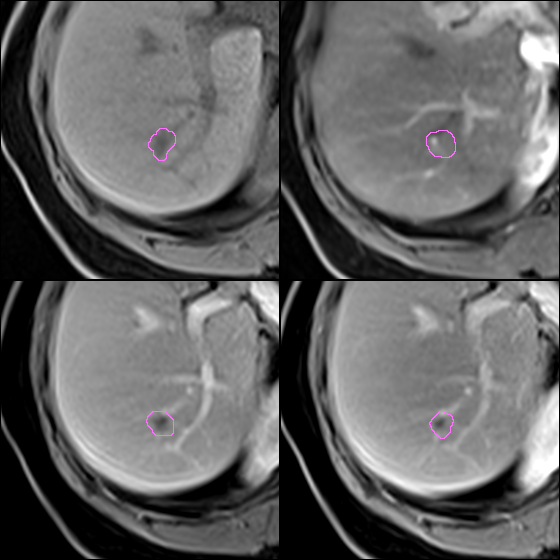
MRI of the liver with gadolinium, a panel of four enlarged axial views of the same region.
Tiles from left to right. Upper row: pre-contrast T1; arterial phase. Lower row: portal venous phase; delayed phase.
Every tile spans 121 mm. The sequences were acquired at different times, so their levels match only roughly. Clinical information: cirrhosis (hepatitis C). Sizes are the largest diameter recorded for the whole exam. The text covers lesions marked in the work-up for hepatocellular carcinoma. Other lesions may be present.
This image shows a 14 mm segment VI lesion. It is hypointense on pre-contrast T1. It has nearly the same signal as the liver in the arterial phase. It shows washout in the portal venous phase. It is darker than the liver in the delayed phase (washout).
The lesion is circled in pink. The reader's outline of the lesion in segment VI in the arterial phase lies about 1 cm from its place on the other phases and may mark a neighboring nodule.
LI-RADS LR-M. Biopsy: moderately differentiated hepatocellular carcinoma.